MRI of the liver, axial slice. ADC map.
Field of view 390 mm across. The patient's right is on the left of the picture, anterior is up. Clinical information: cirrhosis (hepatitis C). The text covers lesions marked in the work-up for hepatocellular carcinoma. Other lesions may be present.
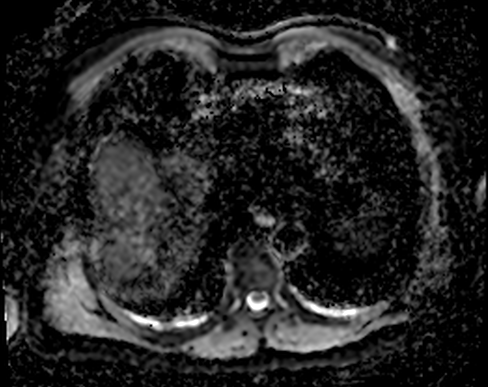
A 7.0 cm observation in segment 8 is seen. It has a higher ADC than the liver. This slice passes off its center.
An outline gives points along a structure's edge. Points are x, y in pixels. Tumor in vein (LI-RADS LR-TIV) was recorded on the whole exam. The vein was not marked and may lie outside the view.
The outline of the observation runs through 112,149 124,149 142,161 145,168 145,176 138,187 126,187 118,185 112,182 104,174 102,171 102,160. Recorded diagnosis: HCC.